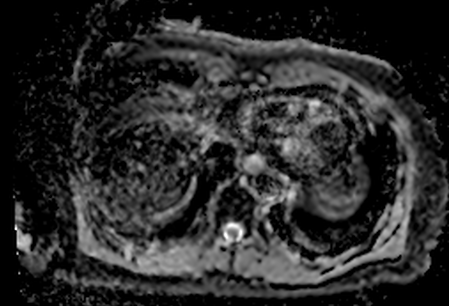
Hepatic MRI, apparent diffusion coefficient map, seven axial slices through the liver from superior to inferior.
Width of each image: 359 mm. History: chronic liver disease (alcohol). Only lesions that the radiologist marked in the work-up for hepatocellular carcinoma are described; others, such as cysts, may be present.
1.
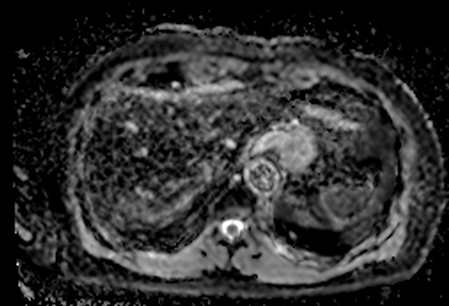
2.
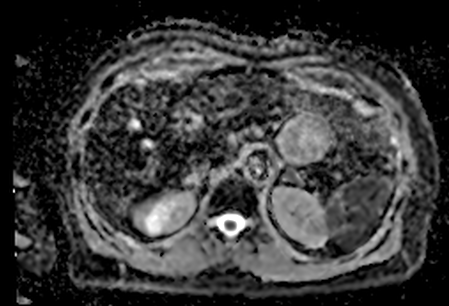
3.
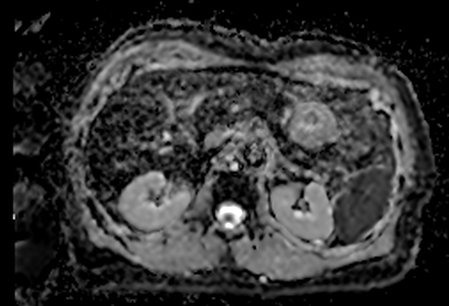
4.
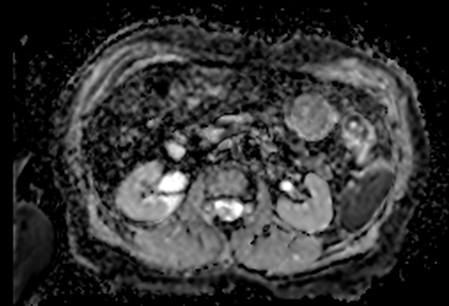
5. A 1.4 cm lesion in segment IV can be seen on the ADC map.
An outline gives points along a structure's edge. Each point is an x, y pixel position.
The outline of the lesion runs through (163, 79) (168, 83) (168, 92) (164, 98) (162, 98) (155, 91) (155, 85).
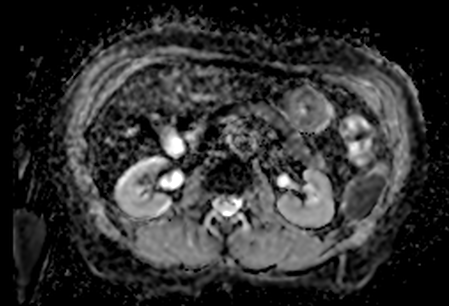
6.
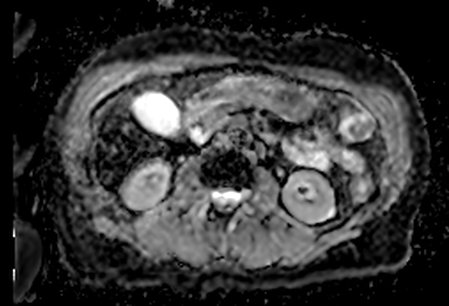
7.
Summary: Marked on the whole exam (one): 1.4 cm lesion in segment IV, LR-5, biopsy-proven HCC. Recorded pattern: single tumor; Barcelona criteria: very early stage. Background liver as recorded for the exam: no cirrhotic distortion.